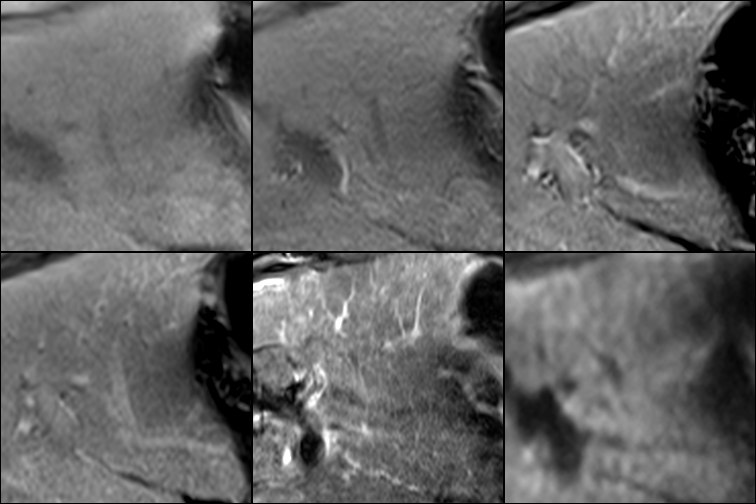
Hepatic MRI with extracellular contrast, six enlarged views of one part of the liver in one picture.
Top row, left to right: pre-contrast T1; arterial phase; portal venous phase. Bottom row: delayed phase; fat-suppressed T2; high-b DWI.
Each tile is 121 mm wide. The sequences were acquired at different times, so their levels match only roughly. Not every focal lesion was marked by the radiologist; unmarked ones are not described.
- Impression: This patient had no HCC. The liver is cirrhotic.